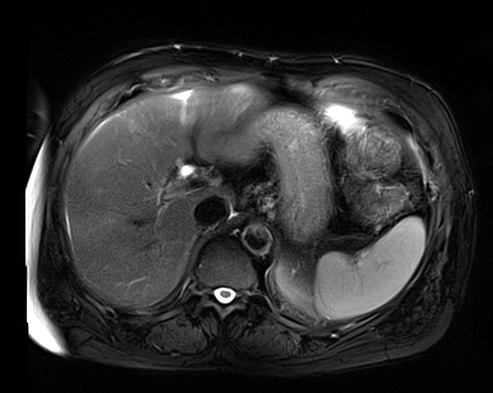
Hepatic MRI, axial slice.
Fat-suppressed T2.
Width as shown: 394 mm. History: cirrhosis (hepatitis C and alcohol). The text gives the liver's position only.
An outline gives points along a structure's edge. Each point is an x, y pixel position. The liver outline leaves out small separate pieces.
The outline of the liver runs through 237,85 245,86 265,95 267,100 229,133 213,158 205,158 199,152 198,142 202,131 202,117 199,116 189,128 187,135 189,152 182,157 176,157 171,162 158,189 155,213 157,215 166,211 170,204 176,200 189,194 198,193 207,188 213,191 210,195 203,196 195,202 192,210 195,233 174,283 166,292 157,297 144,298 135,302 124,302 109,298 95,289 83,275 74,255 65,205 68,176 85,144 109,117 131,104 179,91 210,91.